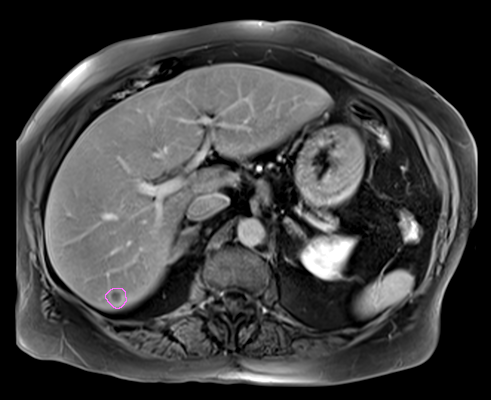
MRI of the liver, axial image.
Fat-suppressed T1, delayed phase.
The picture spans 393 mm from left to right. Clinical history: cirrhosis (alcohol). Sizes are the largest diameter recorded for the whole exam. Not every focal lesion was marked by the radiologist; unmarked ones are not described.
Findings: A 16 mm lesion in segment 7 is seen. It is darker than the liver in the delayed phase (washout) and is bordered by an enhancing capsule.
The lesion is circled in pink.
Impression: With all sequences, the radiologist's category is LI-RADS LR-5. HCC by imaging criteria.